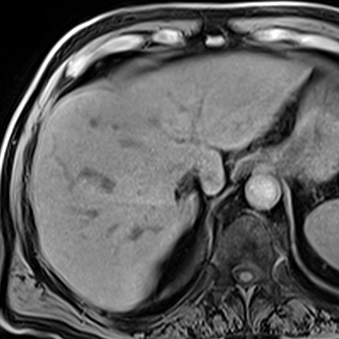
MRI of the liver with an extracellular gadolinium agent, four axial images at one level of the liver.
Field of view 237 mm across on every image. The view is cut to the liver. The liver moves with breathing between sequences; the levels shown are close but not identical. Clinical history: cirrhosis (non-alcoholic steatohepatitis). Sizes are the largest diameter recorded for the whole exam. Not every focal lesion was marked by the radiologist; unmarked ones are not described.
(1/4) Fat-suppressed T1 before contrast.
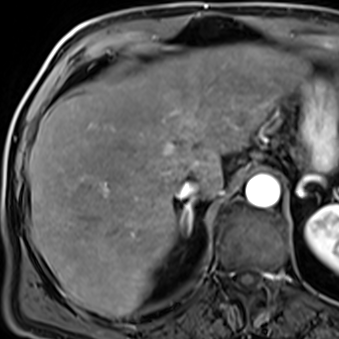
(2/4) T1 fat-sat after contrast, arterial phase.
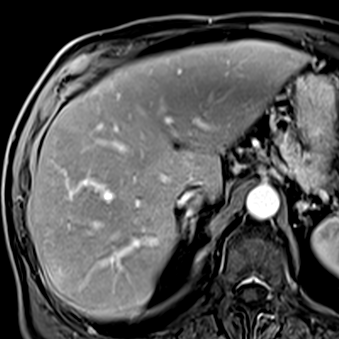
(3/4) Fat-suppressed T1, portal venous phase.
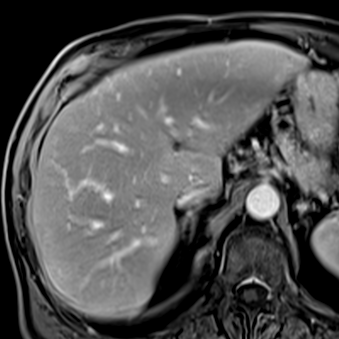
(4/4) Delayed phase T1 with fat suppression.
IMPRESSION: No hepatocellular carcinoma was diagnosed in this patient.